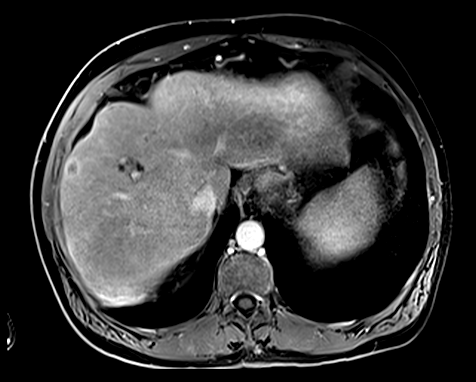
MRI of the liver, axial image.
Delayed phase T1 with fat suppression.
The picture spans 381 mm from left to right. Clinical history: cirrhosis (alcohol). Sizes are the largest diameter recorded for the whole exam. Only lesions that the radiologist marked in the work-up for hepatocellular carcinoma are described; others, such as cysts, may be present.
Findings: A lesion of 15 mm in segment VIII is seen. It is darker than the liver in the delayed phase (washout) and is bordered by an enhancing capsule.
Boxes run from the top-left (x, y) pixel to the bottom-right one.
Position of the lesion: (65, 157) to (79, 177).
IMPRESSION: On the whole exam it was read as LI-RADS LR-5. HCC by imaging criteria.